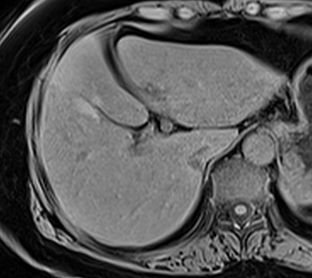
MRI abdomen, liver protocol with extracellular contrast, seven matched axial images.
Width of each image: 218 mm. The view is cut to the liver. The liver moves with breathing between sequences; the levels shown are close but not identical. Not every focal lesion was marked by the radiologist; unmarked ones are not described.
(1/7) Fat-suppressed T1 before contrast.
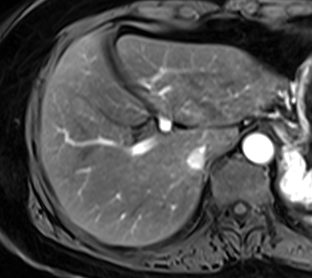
(2/7) Arterial phase T1 with fat suppression.
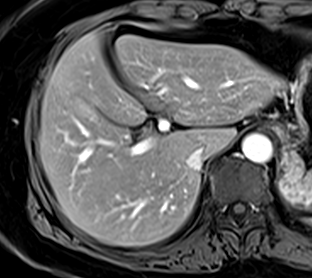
(3/7) Portal venous phase T1 with fat suppression.
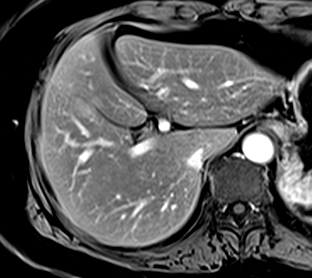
(4/7) Fat-suppressed T1, delayed phase.
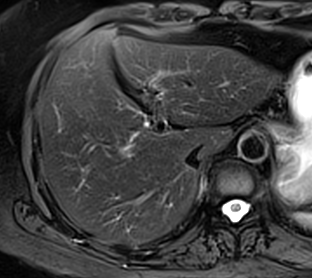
(5/7) Fat-suppressed T2.
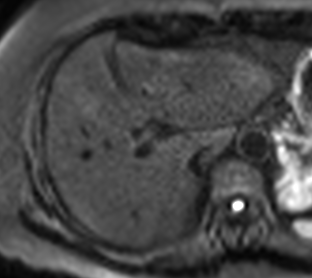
(6/7) Diffusion-weighted, high b-value, b800.
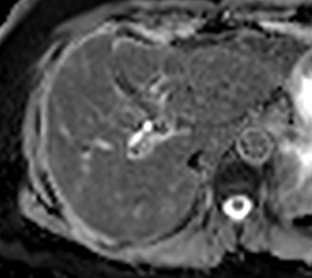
(7/7) ADC map.
Summary: No hepatocellular carcinoma was diagnosed in this patient. No cirrhosis was recorded.